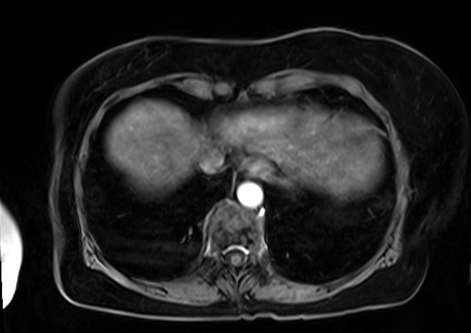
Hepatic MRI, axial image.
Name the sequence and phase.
Arterial phase T1 with fat suppression.
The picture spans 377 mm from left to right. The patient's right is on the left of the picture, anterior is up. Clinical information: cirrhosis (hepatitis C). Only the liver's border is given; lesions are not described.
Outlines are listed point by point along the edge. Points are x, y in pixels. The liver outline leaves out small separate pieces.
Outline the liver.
The liver's border passes through (236, 106) (291, 106) (314, 108) (358, 118) (371, 128) (378, 142) (380, 151) (380, 165) (378, 173) (368, 184) (356, 191) (312, 186) (288, 173) (276, 160) (269, 159) (248, 149) (236, 146) (225, 139) (217, 130) (215, 126) (215, 119) (221, 112). A separate part of the liver in this plane: (138, 102) (158, 102) (168, 105) (200, 127) (201, 145) (192, 156) (187, 173) (182, 181) (169, 189) (155, 189) (145, 186) (113, 155) (110, 150) (109, 135) (111, 129) (115, 123).